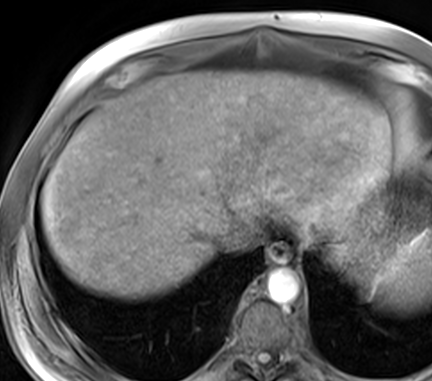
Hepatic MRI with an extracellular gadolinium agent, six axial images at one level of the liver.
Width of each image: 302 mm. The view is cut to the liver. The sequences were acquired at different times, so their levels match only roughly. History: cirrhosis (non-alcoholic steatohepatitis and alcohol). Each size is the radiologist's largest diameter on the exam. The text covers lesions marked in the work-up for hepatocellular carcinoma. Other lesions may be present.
Image 1: Unenhanced T1 fat-sat. The 28 mm segment II nodule cannot be told from the liver on pre-contrast T1.
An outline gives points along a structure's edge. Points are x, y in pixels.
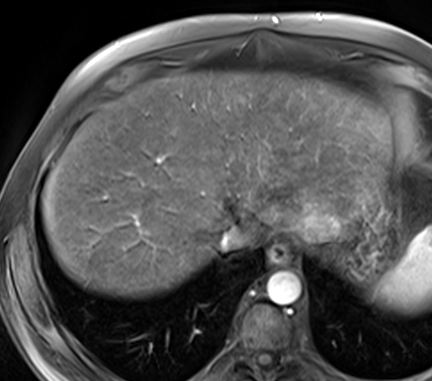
Image 2: Fat-suppressed T1, arterial phase. The nodule is hyperenhancing in the arterial phase. Outline of the nodule: (305, 217) (333, 217) (339, 223) (341, 232) (335, 239) (329, 239) (326, 241) (308, 241) (299, 236) (297, 228) (299, 221).
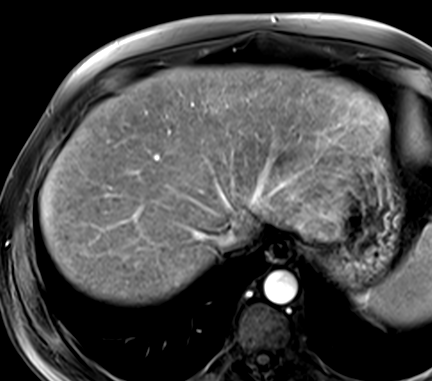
Image 3: T1 fat-sat after contrast, portal venous phase. The nodule is darker than the liver in the portal venous phase (washout). Outline of the nodule: (317, 218) (326, 218) (334, 222) (338, 226) (336, 237) (332, 239) (307, 239) (300, 232) (303, 224).
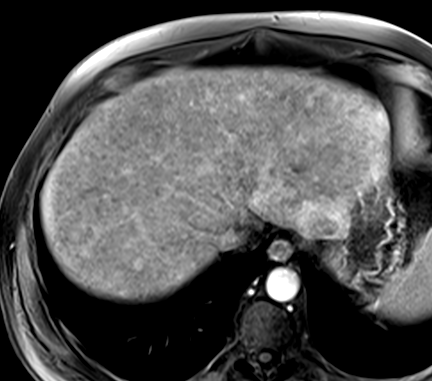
Image 4: Delayed phase T1 with fat suppression. The nodule is darker than the liver in the delayed phase (washout) and has an enhancing capsule. The outline of the nodule runs through (309, 214) (323, 214) (328, 216) (339, 227) (337, 232) (333, 236) (312, 236) (306, 234) (301, 229) (300, 225).
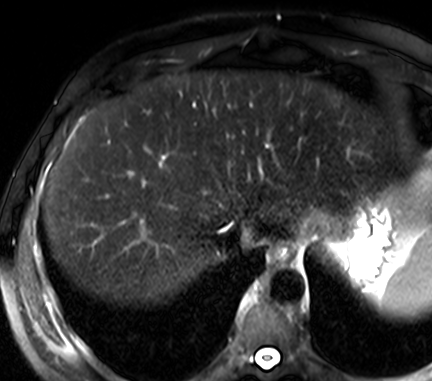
Image 5: T2 fat-sat. The nodule has high signal on T2. Outline of the nodule: (314, 212) (339, 220) (341, 231) (337, 239) (329, 240) (321, 236) (305, 234) (301, 231) (301, 228).
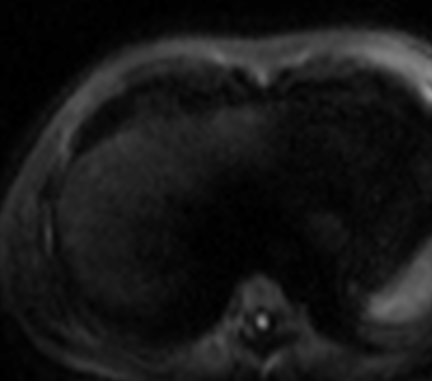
Image 6: Diffusion-weighted, high b-value (b = 800 s/mm²). The nodule is markedly hyperintense on high b-value diffusion. Outline of the nodule: (315, 214) (330, 214) (334, 218) (340, 219) (341, 229) (339, 231) (320, 231) (314, 225).
Conclusion: Nodule of 28 mm in segment II. LI-RADS category LR-5 (definitely HCC). Diagnosed as hepatocellular carcinoma on imaging.